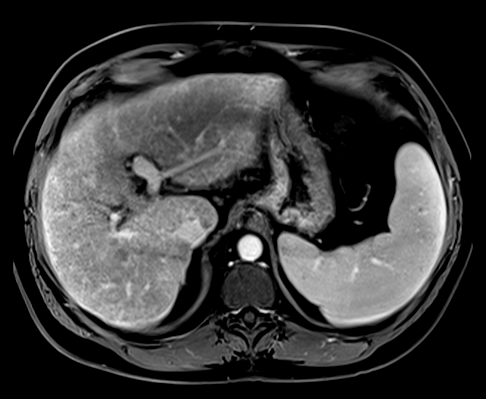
MRI of the liver, axial image.
T1 fat-sat after contrast, delayed phase.
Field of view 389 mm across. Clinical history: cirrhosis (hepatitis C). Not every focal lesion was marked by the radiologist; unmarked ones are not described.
FINDINGS: This image shows a nodule of 29 mm in segment 7. It is darker than the liver in the delayed phase (washout) and has an enhancing capsule. This slice passes off its center.
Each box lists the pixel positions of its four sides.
Position of the nodule: left=108, top=236, right=126, bottom=262.